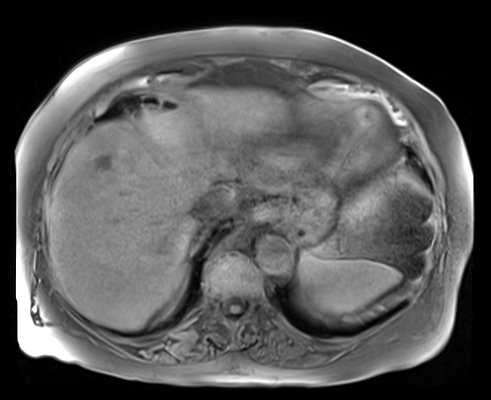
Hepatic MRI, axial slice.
Pre-contrast T1 with fat suppression.
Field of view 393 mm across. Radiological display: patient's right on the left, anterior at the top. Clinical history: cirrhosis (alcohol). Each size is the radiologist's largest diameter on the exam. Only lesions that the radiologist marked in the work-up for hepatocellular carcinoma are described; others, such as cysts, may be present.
FINDINGS: 57 mm segment 8 lesion. It is about isointense to the liver on pre-contrast T1.
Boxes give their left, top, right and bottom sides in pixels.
Bounding box of the lesion: left=93, top=127, right=141, bottom=175.